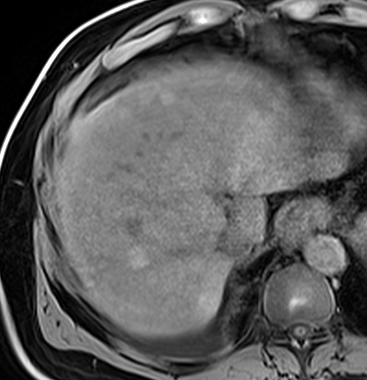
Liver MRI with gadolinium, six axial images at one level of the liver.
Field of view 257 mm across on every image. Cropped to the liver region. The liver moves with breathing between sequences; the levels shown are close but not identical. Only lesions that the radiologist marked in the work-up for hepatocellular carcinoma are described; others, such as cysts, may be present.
Image 1 of 6: Fat-suppressed T1 before contrast. A nodule in segment 2 is visible on pre-contrast T1.
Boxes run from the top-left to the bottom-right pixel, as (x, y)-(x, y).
Position of the nodule: (160, 90)-(175, 104).
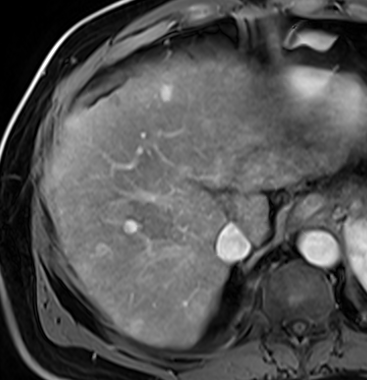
Image 2 of 6: Fat-suppressed T1, arterial phase. The nodule shows arterial phase hyperenhancement. Bounding box of the nodule: (162, 84)-(170, 102).
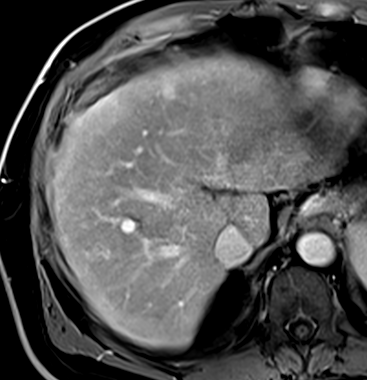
Image 3 of 6: Portal venous phase T1 with fat suppression. The nodule remains hyperintense to the liver in the portal venous phase without washout and shows no capsule. Bounding box of the nodule: (161, 84)-(173, 100).
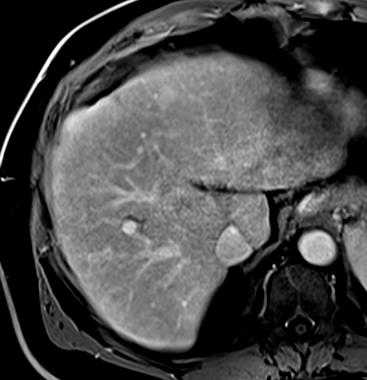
Image 4 of 6: Delayed phase T1 with fat suppression. The nodule stays brighter than the liver in the delayed phase (no washout). Bounding box of the nodule: (157, 85)-(173, 110).
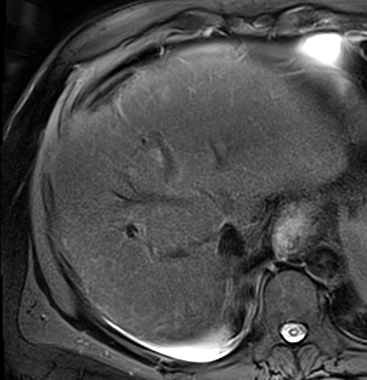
Image 5 of 6: T2 with fat suppression. The nodule cannot be told from the liver on T2.
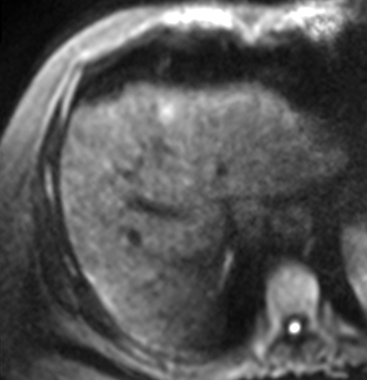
Image 6 of 6: DWI at high b-value, b800. The nodule has high signal on high b-value diffusion. Position of the nodule: (159, 105)-(171, 122).
- Findings: These views pass off its widest part.
- Impression: Nodule in segment 2. Major features: arterial phase hyperenhancement. LR-4 (probably HCC). The major features alone give LR-3; ancillary features allow a step up to LR-4. The radiologist's working diagnosis was a dysplastic nodule.